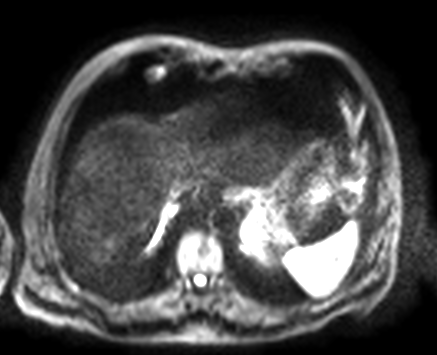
MRI of the liver, DWI at high b-value, b800, seven axial slices through the liver from superior to inferior.
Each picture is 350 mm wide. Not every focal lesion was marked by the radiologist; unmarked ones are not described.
Image 1 of 7
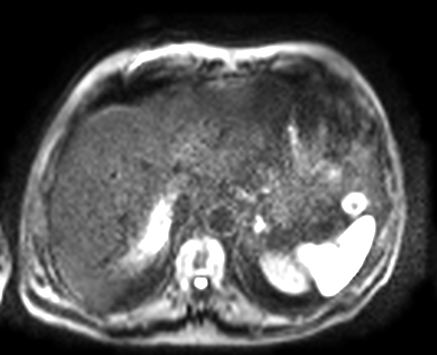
Image 2 of 7
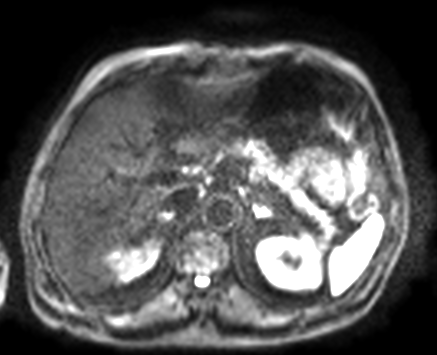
Image 3 of 7
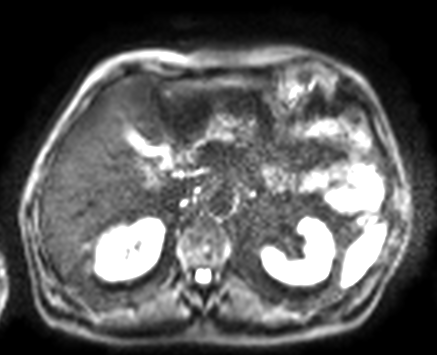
Image 4 of 7
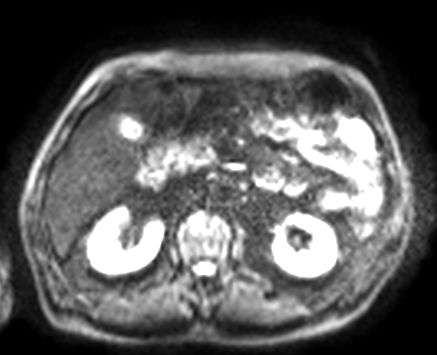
Image 5 of 7
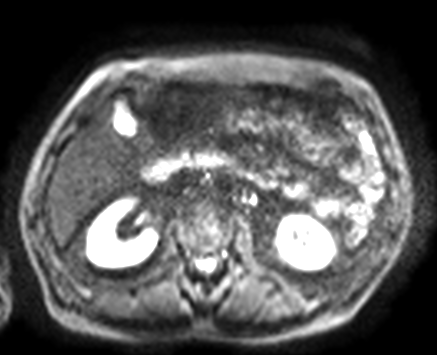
Image 6 of 7
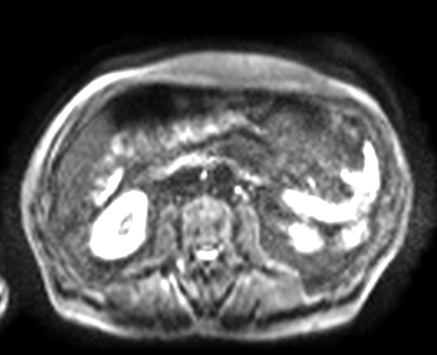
Image 7 of 7
- Impression: No hepatocellular carcinoma was diagnosed in this patient. No cirrhosis was recorded.